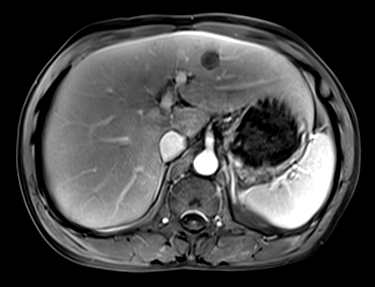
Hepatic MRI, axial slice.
Fat-suppressed T1, portal venous phase.
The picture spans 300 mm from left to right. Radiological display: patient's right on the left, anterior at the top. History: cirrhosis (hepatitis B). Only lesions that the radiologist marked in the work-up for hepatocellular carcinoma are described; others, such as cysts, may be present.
Findings: A 1.2 cm segment 2 lesion is seen. It has nearly the same signal as the liver in the portal venous phase and shows no capsule. The radiologist also recorded washout in the portal venous phase, which is at most subtle on this image. A lesion of 1.8 cm in segment 2 is seen. It is darker than the liver in the portal venous phase (washout). An enhancing capsule in the portal venous phase was recorded for this lesion.
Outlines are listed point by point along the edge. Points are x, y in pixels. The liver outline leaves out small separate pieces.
Outline of the 12 mm lesion in segment 2: 178,50 183,50 184,58 178,58 176,56 176,52. Outline of the 18 mm lesion in segment 2: 206,51 214,51 218,54 218,65 211,70 207,70 202,67 202,54.
Impression: Whole exam. The 12 mm lesion in segment 2: LR-5, HCC by imaging. The 18 mm lesion in segment 2: LR-5, HCC by imaging.
The outline of the liver runs through 187,34 225,35 233,38 242,38 253,43 270,44 282,50 303,72 306,83 312,92 313,114 310,129 307,132 305,131 298,120 291,101 281,92 269,92 242,107 236,107 222,113 211,114 208,122 202,130 189,142 177,157 174,157 168,163 166,167 166,177 163,183 153,200 147,206 143,216 138,221 129,226 111,227 109,229 84,227 71,221 55,202 49,189 46,171 46,147 44,145 44,131 46,129 49,109 52,106 53,93 62,74 75,63 128,41 136,40 138,38 154,37 156,35.